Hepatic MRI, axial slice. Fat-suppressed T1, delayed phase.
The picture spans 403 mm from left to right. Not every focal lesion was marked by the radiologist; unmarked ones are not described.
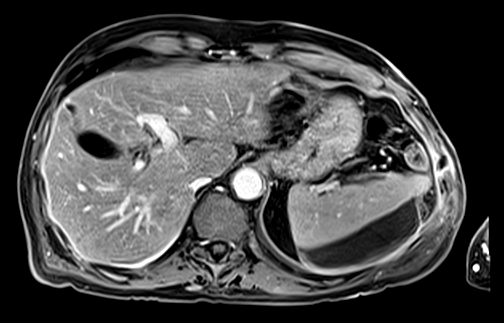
There is a lesion of 35 mm in segment 7. It shows washout in the delayed phase. It is cut away from its widest part here. An enhancing capsule in the delayed phase was recorded for this lesion.
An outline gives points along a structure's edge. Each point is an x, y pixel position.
The outline of the lesion runs through 163,202 175,202 177,204 177,209 181,214 181,222 174,229 165,225 158,217 158,210. With all sequences, the radiologist's category is LI-RADS LR-5. Biopsy showed well differentiated hepatocellular carcinoma.